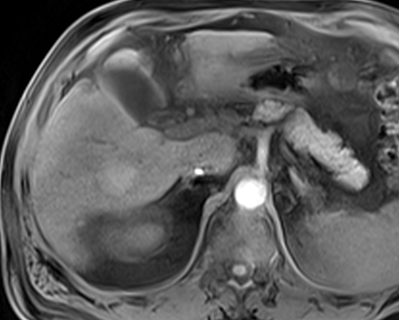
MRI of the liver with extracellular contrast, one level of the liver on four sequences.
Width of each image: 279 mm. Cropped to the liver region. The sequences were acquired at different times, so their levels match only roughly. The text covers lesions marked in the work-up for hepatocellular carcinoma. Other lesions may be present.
(1/4) Unenhanced T1 fat-sat. A 34 mm segment V lesion is brighter than the liver on pre-contrast T1.
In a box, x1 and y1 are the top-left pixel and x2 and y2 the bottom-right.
Position of the lesion: x1=97 y1=160 x2=134 y2=194.
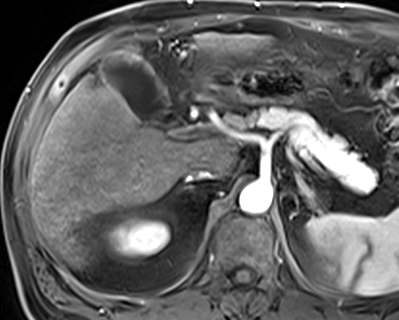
(2/4) Arterial phase T1 with fat suppression. The lesion is about isointense to the liver in the arterial phase. Bounding box of the lesion: x1=97 y1=155 x2=140 y2=196.
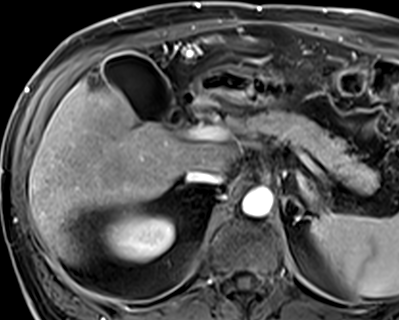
(3/4) Fat-suppressed T1, portal venous phase. The lesion is darker than the liver in the portal venous phase (washout). Position of the lesion: x1=97 y1=156 x2=140 y2=192.
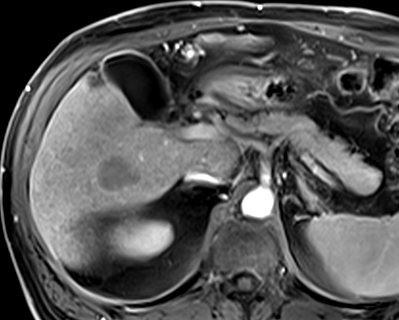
(4/4) Delayed phase T1 with fat suppression. The lesion is darker than the liver in the delayed phase (washout). Position of the lesion: x1=97 y1=156 x2=142 y2=192.
Reading: The radiologist also recorded an enhancing capsule. Arterial phase hyperenhancement was recorded for this lesion but is not obvious on these images.
Conclusion: 34 mm lesion in segment V. Major LI-RADS features recorded: arterial phase hyperenhancement, washout and an enhancing capsule. Also recorded: nodule-in-nodule architecture and fat in the lesion. LR-5 (definitely HCC). Biopsy showed well differentiated hepatocellular carcinoma.